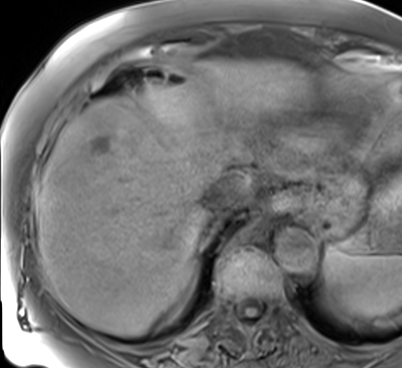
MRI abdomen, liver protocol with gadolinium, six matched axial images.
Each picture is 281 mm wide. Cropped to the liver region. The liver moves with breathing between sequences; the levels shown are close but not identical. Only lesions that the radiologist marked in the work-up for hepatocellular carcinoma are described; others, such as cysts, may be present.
Image 1 of 6: Fat-suppressed T1 before contrast. A 5.7 cm segment 8 mass has nearly the same signal as the liver on pre-contrast T1.
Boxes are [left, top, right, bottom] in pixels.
Bounding box of the mass: [89, 104, 144, 159].
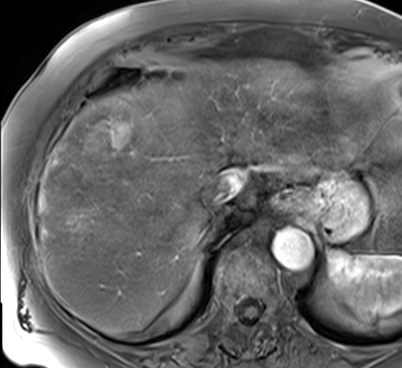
Image 2 of 6: Fat-suppressed T1, arterial phase. The mass shows arterial phase hyperenhancement. The mass lies within [84, 121, 139, 159].
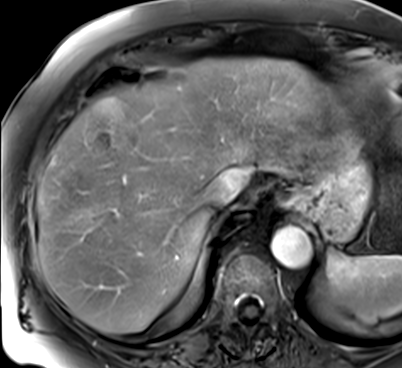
Image 3 of 6: Fat-suppressed T1, portal venous phase. The mass is partly darker than the liver in the portal venous phase (subtle washout). Bounding box of the mass: [84, 111, 137, 159].
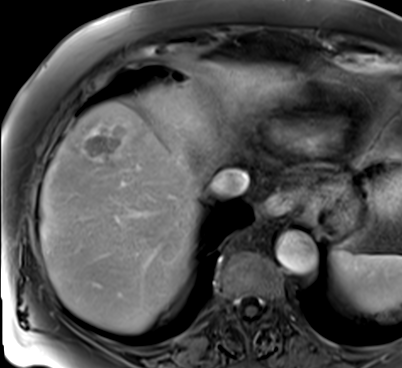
Image 4 of 6: Delayed phase T1 with fat suppression. The mass is darker than the liver in the delayed phase (washout) and is bordered by an enhancing capsule. The mass lies within [82, 116, 134, 161].
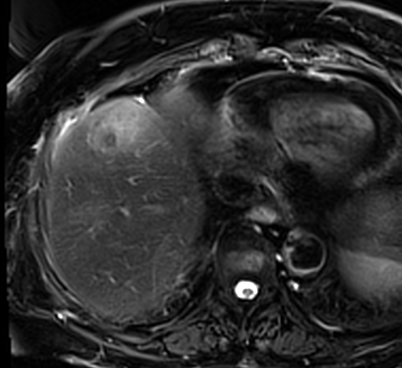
Image 5 of 6: T2 fat-sat. The mass is hyperintense on T2. Bounding box of the mass: [87, 100, 148, 154].
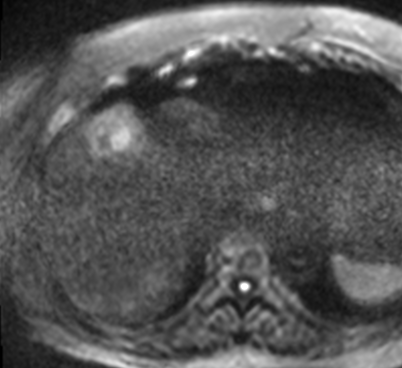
Image 6 of 6: Diffusion-weighted, high b-value, b800. The mass is hyperintense on high b-value diffusion. The mass lies within [88, 103, 143, 155].
Findings: These views pass off its widest part.
IMPRESSION: 5.7 cm segment 8 mass. Major LI-RADS features recorded: arterial phase hyperenhancement, washout and an enhancing capsule. Further features on the exam: mosaic architecture and fat in the lesion. LR-5 (definitely HCC). Diagnosed as hepatocellular carcinoma on imaging.